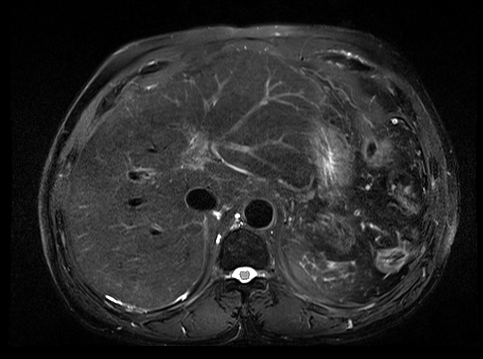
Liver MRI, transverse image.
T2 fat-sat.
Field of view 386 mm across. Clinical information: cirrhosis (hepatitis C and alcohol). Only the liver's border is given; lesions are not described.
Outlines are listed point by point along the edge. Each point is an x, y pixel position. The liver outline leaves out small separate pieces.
The liver's border passes through 240,51 261,52 274,57 287,68 295,71 308,80 320,93 320,111 311,132 311,146 313,153 312,178 305,185 297,186 273,176 258,175 242,183 220,206 217,197 206,186 193,186 188,188 184,193 185,204 188,208 200,212 203,219 202,240 196,268 189,282 169,298 148,304 132,303 102,290 85,269 74,245 69,224 71,184 74,172 88,145 114,113 137,97 185,80 209,60.